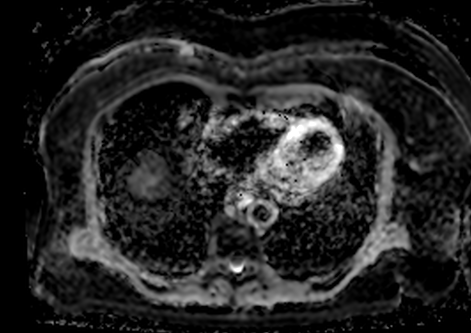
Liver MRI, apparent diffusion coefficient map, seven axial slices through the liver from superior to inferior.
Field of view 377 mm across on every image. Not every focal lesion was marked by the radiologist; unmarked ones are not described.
Image 1
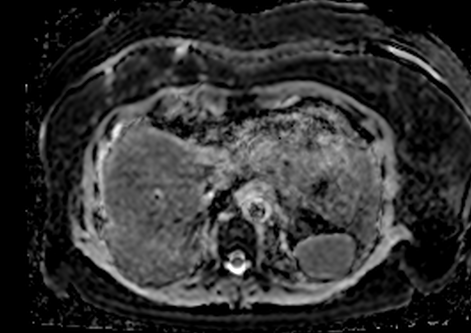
Image 2
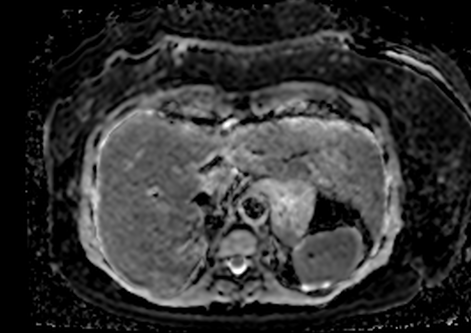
Image 3: A 16 mm segment VIII nodule has a higher ADC than the liver.
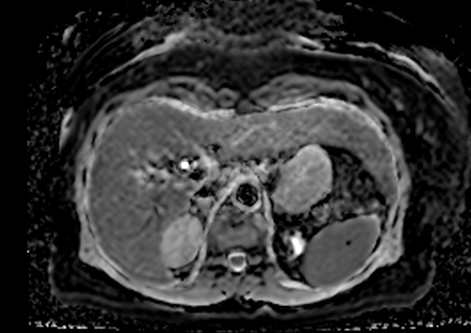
Image 4
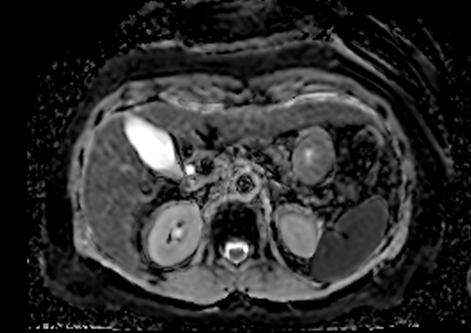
Image 5
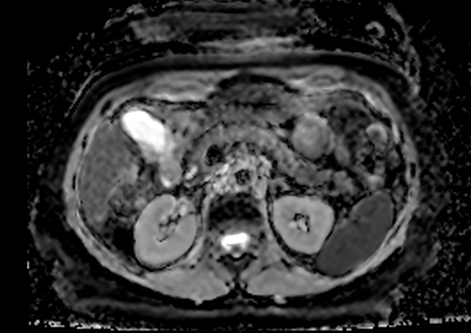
Image 6
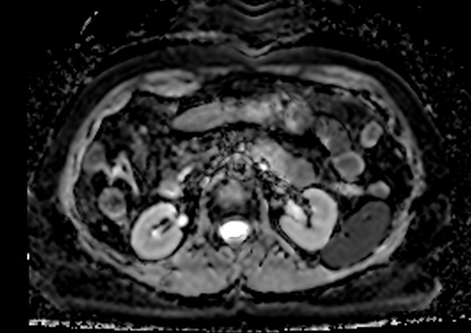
Image 7
Summary: Marked on the whole exam (one): nodule of 16 mm in segment VIII, recorded as HCC. Recorded pattern: single tumor; Barcelona criteria: very early stage. The liver is cirrhotic. The radiologist recorded mild cirrhotic distortion.